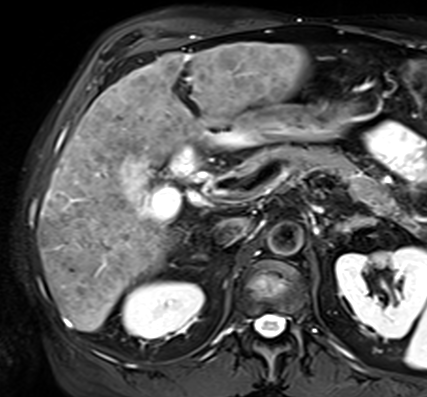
MRI abdomen, liver protocol with extracellular contrast, six matched axial images.
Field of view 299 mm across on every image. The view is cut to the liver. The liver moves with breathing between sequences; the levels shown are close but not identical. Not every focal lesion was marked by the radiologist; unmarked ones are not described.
Image 1: Fat-suppressed T2.
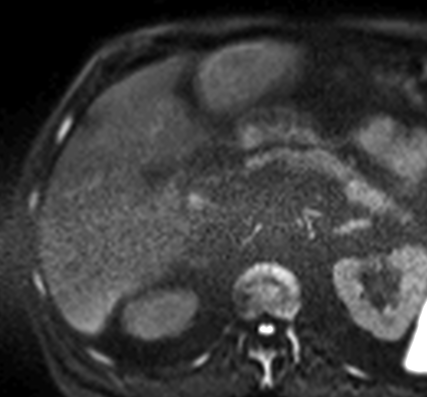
Image 2: DWI at high b-value (b = 800).
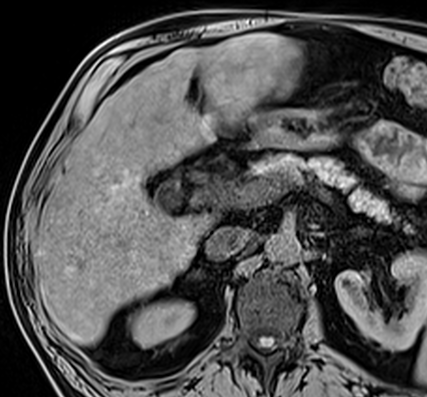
Image 3: Pre-contrast T1 with fat suppression.
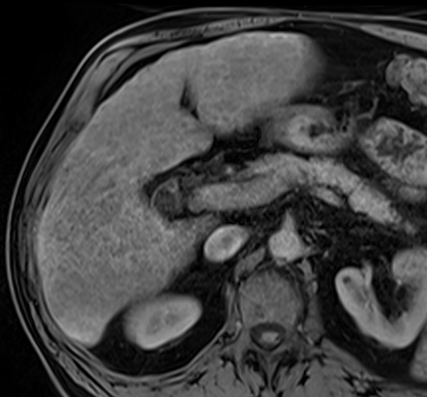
Image 4: Fat-suppressed T1, arterial phase.
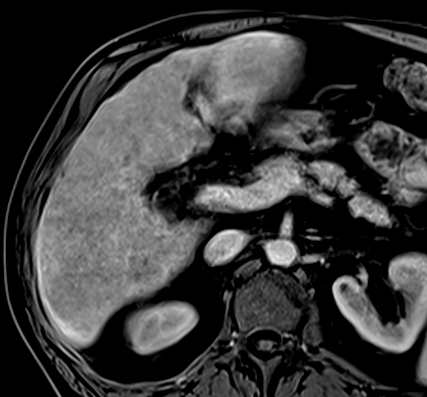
Image 5: Portal venous phase T1 with fat suppression.
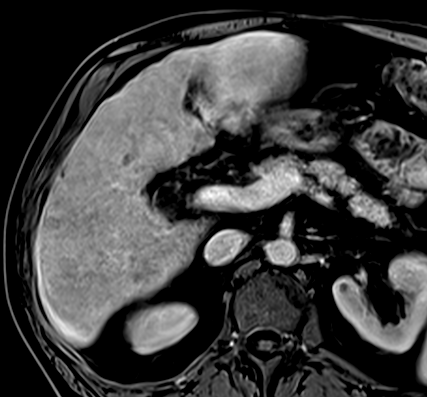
Image 6: Delayed phase T1 with fat suppression.
IMPRESSION: This patient had no HCC. Known cirrhosis.